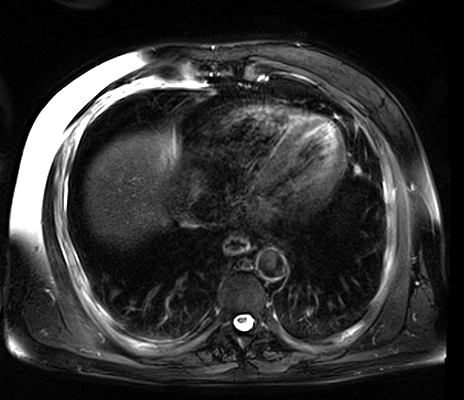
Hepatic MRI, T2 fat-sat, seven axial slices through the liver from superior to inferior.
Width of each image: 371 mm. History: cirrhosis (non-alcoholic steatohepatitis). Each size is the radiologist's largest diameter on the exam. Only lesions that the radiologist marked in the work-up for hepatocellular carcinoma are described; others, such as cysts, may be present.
(1/7)
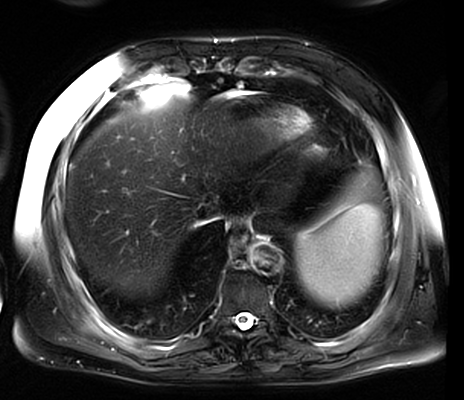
(2/7)
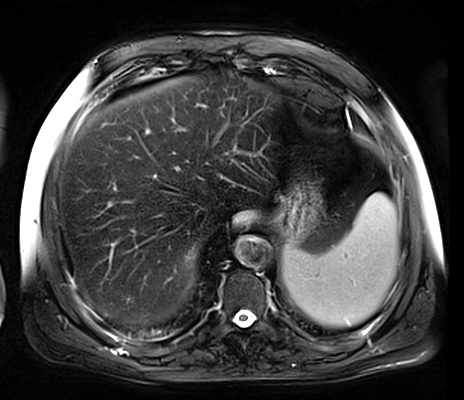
(3/7)
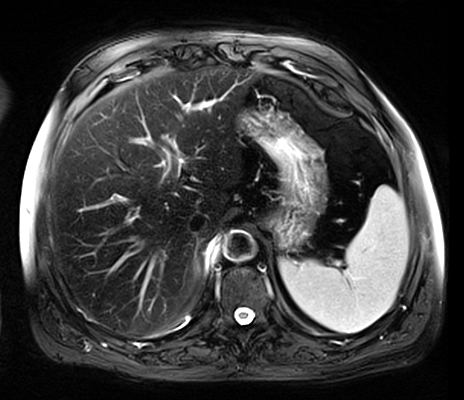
(4/7)
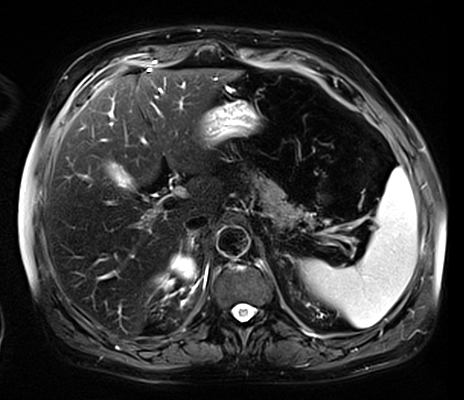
(5/7)
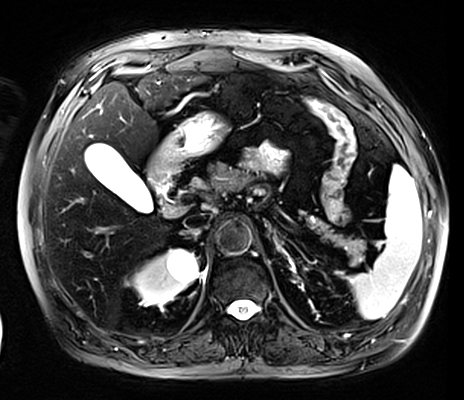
(6/7)
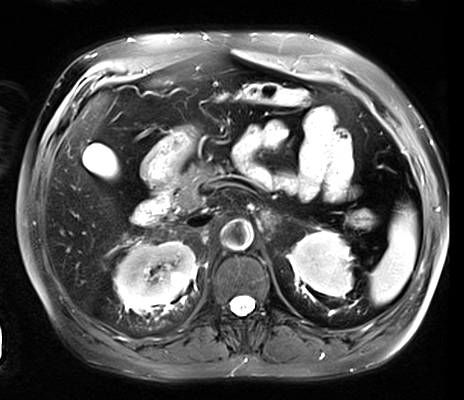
(7/7)
Conclusion: No hepatocellular carcinoma was diagnosed in this patient.